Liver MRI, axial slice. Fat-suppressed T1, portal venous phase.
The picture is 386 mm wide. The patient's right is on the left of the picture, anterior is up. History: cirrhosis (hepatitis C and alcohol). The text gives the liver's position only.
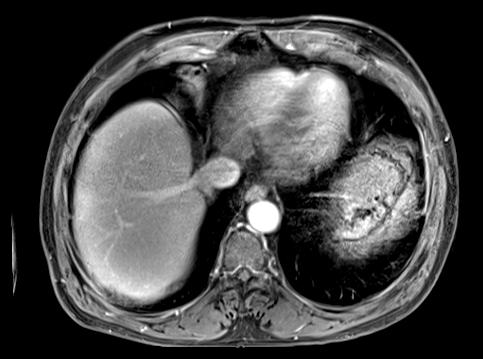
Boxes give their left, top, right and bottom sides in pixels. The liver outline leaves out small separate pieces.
Bounding box of the liver: left=77, top=103, right=213, bottom=301.